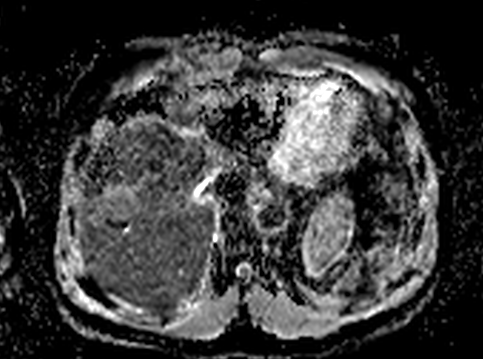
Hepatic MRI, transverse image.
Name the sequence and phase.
Apparent diffusion coefficient map.
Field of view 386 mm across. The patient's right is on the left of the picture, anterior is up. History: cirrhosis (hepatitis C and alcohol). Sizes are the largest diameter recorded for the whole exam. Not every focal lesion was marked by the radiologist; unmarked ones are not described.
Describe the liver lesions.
Mass of 37 mm in segment 8. It has a higher ADC than the liver.
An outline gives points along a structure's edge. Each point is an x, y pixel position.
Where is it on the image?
The outline of the mass runs through (118, 188) (125, 188) (133, 192) (138, 197) (138, 212) (125, 219) (109, 219) (102, 209) (102, 195) (106, 191) (115, 191).
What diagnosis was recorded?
On the whole exam it was read as LI-RADS category LR-5 (definitely HCC). Tissue diagnosis: moderately differentiated HCC.